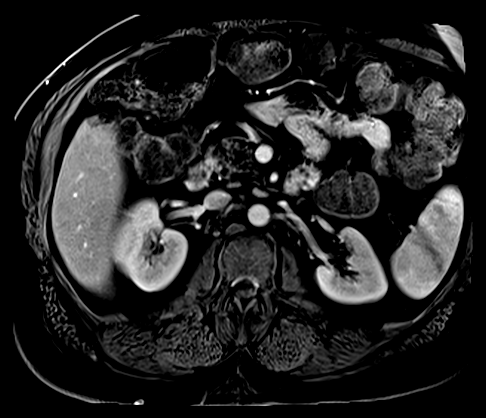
Liver MRI, axial image.
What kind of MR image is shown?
Fat-suppressed T1, portal venous phase.
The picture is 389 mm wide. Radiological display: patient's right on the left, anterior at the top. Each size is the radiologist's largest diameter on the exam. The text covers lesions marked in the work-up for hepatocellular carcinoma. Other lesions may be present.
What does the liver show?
No HCC was found on this exam. No cirrhosis was recorded.
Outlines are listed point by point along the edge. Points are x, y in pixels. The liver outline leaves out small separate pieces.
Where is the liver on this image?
Liver outline: 87,123 93,123 98,126 110,138 114,155 116,157 117,178 119,180 119,191 117,193 117,201 114,208 113,221 111,223 107,275 104,280 104,285 100,286 88,284 81,279 71,266 57,239 53,217 54,190 59,180 60,171 75,137.